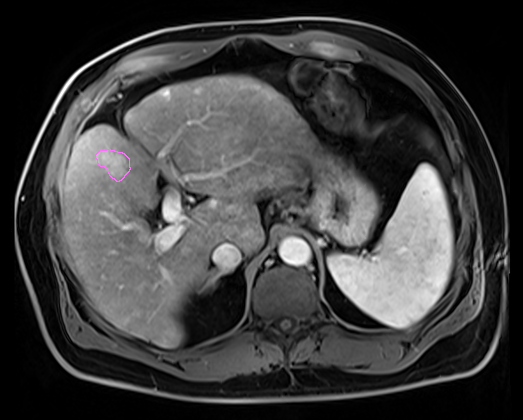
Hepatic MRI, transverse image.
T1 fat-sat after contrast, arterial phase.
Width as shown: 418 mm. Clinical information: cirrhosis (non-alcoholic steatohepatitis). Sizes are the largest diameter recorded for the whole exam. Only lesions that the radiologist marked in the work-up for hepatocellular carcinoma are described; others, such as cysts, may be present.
Reading: There is a 32 mm segment 4 observation. It is hyperenhancing in the arterial phase.
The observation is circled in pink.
IMPRESSION: With all sequences, the radiologist's category is LI-RADS LR-5. Diagnosed as hepatocellular carcinoma on imaging.